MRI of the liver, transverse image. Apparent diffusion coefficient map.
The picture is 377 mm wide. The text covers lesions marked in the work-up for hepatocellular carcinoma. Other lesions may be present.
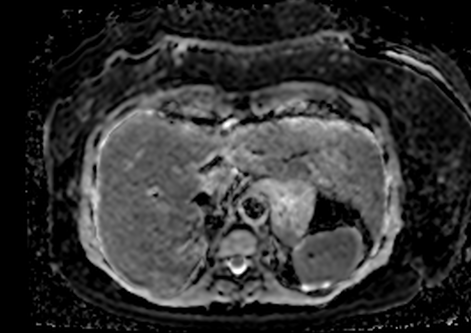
There is a 1.6 cm segment VIII nodule. It is bright on the ADC map. This slice passes off its center. Recorded as hepatocellular carcinoma.